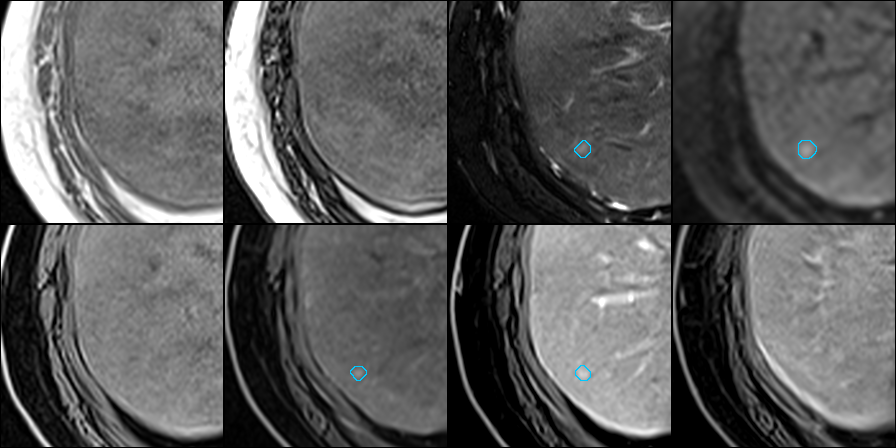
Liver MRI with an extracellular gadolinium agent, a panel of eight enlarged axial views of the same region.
Tiles from left to right. Upper row: in-phase T1; opposed-phase T1; fat-suppressed T2; high-b DWI. Lower row: pre-contrast T1; arterial phase; portal venous phase; delayed phase.
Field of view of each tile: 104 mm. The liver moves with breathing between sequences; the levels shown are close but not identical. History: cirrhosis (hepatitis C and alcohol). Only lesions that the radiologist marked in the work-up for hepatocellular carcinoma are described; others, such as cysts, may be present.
{"findings": "There is an observation of 6 mm in segment 6. It is brighter than the liver on T2. It is brighter than the liver on high b-value diffusion. It shows arterial phase hyperenhancement. It stays brighter than the liver in the portal venous phase (no washout) and has no enhancing capsule. It cannot be told from the liver on pre-contrast T1 or in the delayed phase.",
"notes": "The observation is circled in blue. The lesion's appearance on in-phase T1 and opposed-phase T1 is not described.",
"impression": "Observation of 6 mm in segment 6. Major features: arterial phase hyperenhancement. LI-RADS LR-4. The major features alone give LR-3; ancillary features allow a step up to LR-4. Recorded as a presumed dysplastic nodule; not diagnosed as HCC."}